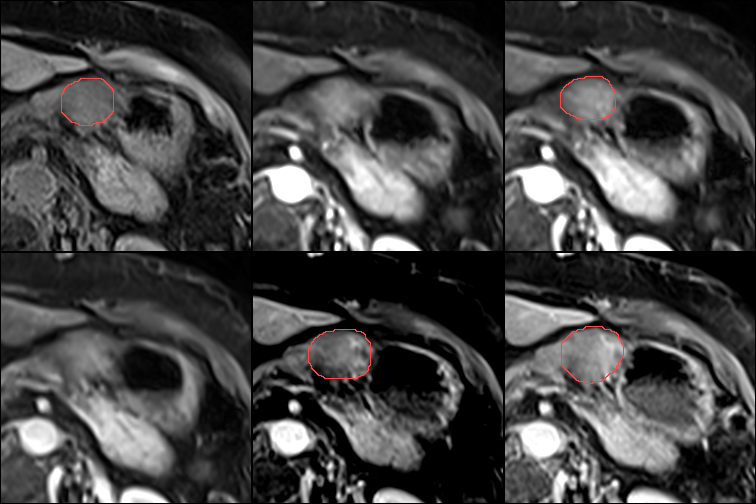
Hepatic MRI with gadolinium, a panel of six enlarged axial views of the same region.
Tiles from left to right. Upper row: pre-contrast T1; first of three arterial acquisitions; arterial phase, second of three in one breath-hold. Lower row: arterial phase, third of three in one breath-hold; portal venous phase; delayed phase.
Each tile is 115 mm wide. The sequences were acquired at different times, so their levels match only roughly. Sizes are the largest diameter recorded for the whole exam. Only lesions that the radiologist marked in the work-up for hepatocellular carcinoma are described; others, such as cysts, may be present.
Findings: There is an observation of 32 mm in the liver. It can be seen on pre-contrast T1. It can be seen in the arterial phase. It is visible in the portal venous phase. It can be seen in the delayed phase.
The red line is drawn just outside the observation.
Impression: 32 mm observation in the liver. Further features on the exam: fat in the lesion and necrosis. LR-5, definitely HCC. Biopsy: moderately differentiated hepatocellular carcinoma.